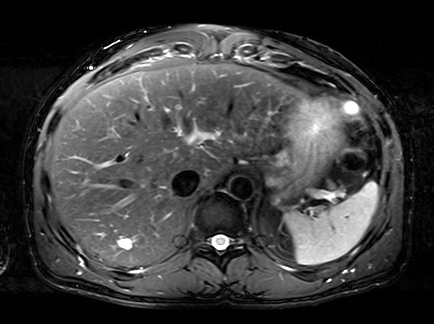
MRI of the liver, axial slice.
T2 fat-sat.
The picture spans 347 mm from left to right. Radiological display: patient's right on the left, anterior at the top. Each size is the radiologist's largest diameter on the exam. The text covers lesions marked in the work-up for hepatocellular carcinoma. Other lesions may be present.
IMPRESSION: This patient had no HCC. No cirrhosis was recorded.
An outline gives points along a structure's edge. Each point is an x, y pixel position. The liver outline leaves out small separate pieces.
Liver outline: 199,64 229,64 241,66 265,74 296,90 297,94 295,104 288,119 287,128 281,143 272,149 264,151 248,151 235,154 224,172 199,193 196,192 200,181 198,174 192,169 180,170 171,182 171,189 176,194 182,196 186,204 183,212 183,223 173,245 158,258 143,263 119,263 105,258 81,242 69,230 62,215 54,183 54,152 60,128 68,115 75,108 95,92 108,85 135,74 158,72.